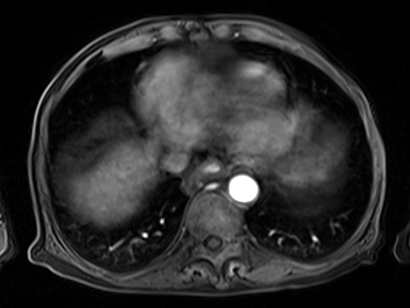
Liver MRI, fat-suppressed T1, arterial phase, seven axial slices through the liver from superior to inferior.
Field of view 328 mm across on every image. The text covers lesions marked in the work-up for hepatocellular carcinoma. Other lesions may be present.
(1/7)
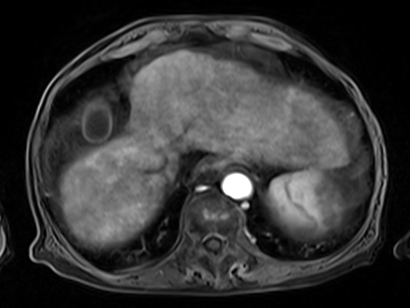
(2/7)
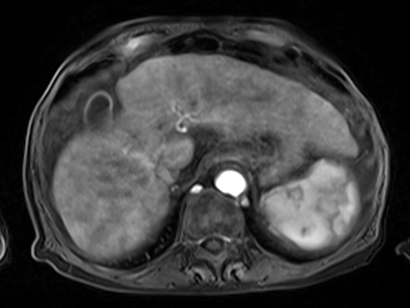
(3/7)
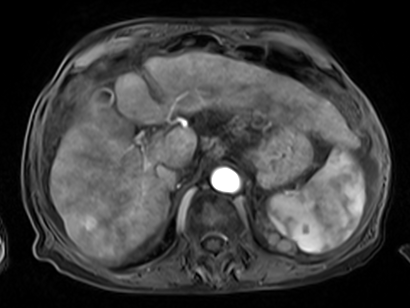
(4/7) A 13 mm observation in segment VII is hyperenhancing in the arterial phase.
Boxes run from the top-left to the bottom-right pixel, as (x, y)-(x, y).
Position of the observation: (85, 216)-(97, 230).
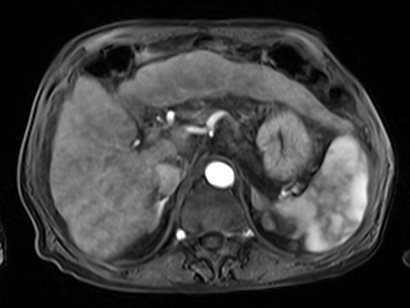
(5/7)
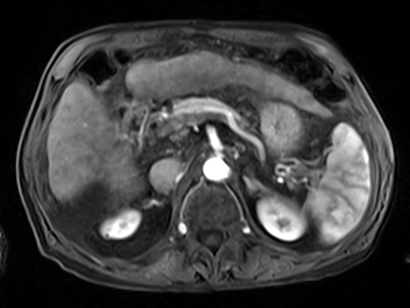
(6/7)
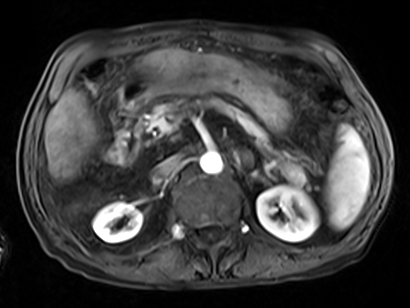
(7/7)
- Impression: Marked on the whole exam (one): 13 mm segment VII observation, LR-5, biopsy-proven HCC. Recorded pattern: single tumor; Barcelona criteria: very early stage. The liver is cirrhotic. Background liver as recorded for the exam: extensive cirrhotic distortion, a nodular contour and varices as a sign of portal hypertension.